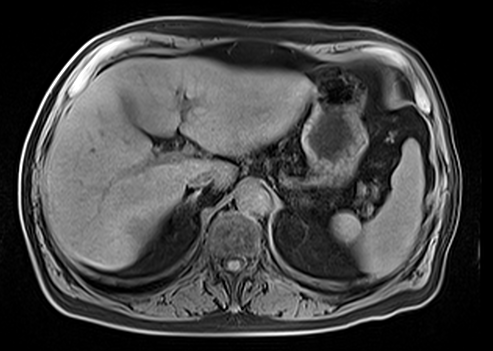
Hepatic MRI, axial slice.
Unenhanced T1 fat-sat.
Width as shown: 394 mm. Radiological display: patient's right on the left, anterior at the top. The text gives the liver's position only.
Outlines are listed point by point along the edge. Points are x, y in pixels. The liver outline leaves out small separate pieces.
The liver's border passes through 164,57 197,58 199,60 207,60 215,63 223,68 246,69 248,71 282,71 284,69 294,69 304,74 304,77 309,82 313,83 313,92 299,106 296,118 287,132 279,140 262,151 247,153 235,159 240,163 239,165 242,172 238,181 234,185 229,187 218,187 215,185 205,184 203,182 196,182 189,186 181,194 181,197 176,202 170,216 154,240 129,268 126,270 99,270 97,268 89,268 78,263 71,251 60,242 46,214 46,163 50,145 54,140 63,113 83,88 100,71 108,68 113,63 126,58.